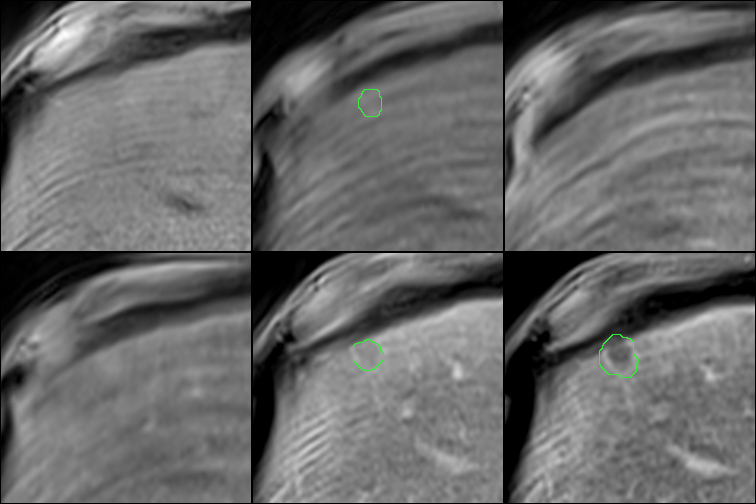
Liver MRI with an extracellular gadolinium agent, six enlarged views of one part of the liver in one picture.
Top row, left to right: pre-contrast T1; first of three arterial acquisitions; arterial phase, second of three in one breath-hold. Bottom row: arterial phase, third of three in one breath-hold; portal venous phase; delayed phase.
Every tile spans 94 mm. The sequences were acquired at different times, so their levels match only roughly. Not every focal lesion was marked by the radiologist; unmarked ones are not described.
There is a lesion of 17 mm in segment VIII. It is brighter than the liver in the arterial phase. It shows subtle washout in the portal venous phase and is bordered by an enhancing capsule. It washes out in the delayed phase. It is not visible on pre-contrast T1. These views pass off its widest part.
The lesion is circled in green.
Major features: arterial phase hyperenhancement, washout and an enhancing capsule. LI-RADS category LR-5 (definitely HCC). Diagnosed as hepatocellular carcinoma on imaging.